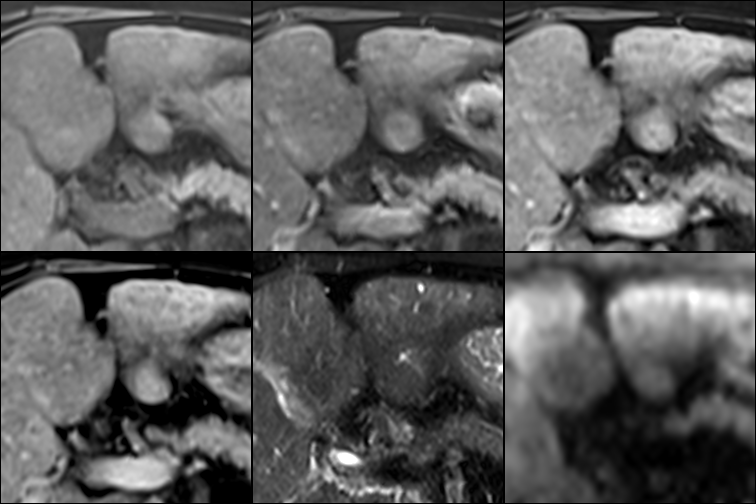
Hepatic MRI with extracellular contrast, six enlarged views of one part of the liver in one picture.
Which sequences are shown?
Tiles from left to right. Upper row: pre-contrast T1; arterial phase; portal venous phase. Lower row: delayed phase; fat-suppressed T2; high-b DWI.
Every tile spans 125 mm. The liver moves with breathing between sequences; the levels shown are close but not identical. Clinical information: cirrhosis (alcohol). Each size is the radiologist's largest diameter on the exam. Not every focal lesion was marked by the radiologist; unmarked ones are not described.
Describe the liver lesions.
This image shows a 25 mm nodule in segment III. It is brighter than the liver on pre-contrast T1. It shows arterial phase hyperenhancement. It is brighter than the liver in the portal venous phase. It is brighter than the liver in the delayed phase. It can be seen on T2. It has nearly the same signal as the liver on high b-value diffusion. The radiologist also recorded an enhancing capsule. Washout was recorded for this lesion but is not obvious on these views.
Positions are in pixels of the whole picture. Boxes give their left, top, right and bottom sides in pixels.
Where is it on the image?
Position of the nodule on the high-b DWI tile: left=637, top=368, right=669, bottom=400.
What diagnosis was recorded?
Nodule of 25 mm in segment III. Further features on the exam: fat in the lesion. LI-RADS LR-5. Diagnosed as hepatocellular carcinoma on imaging.